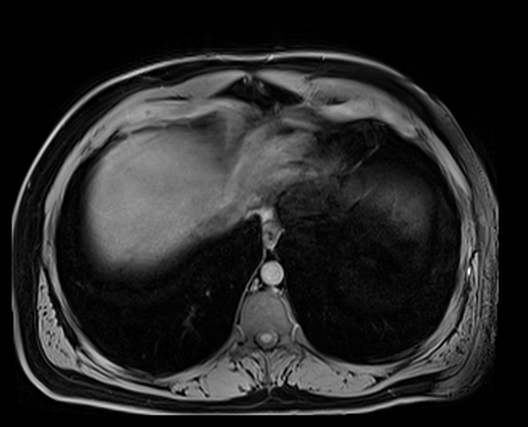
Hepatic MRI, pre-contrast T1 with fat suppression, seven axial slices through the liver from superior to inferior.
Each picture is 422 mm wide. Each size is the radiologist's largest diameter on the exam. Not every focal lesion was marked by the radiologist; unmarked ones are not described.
Image 1 of 7
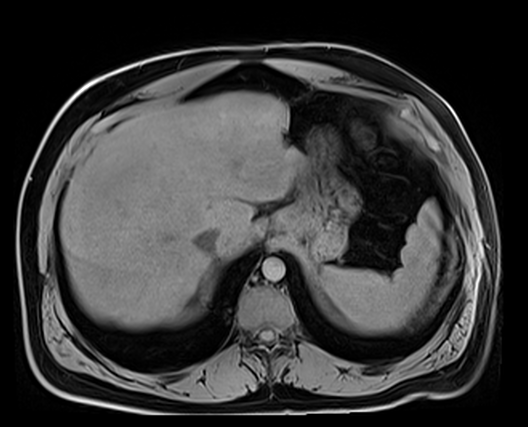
Image 2 of 7
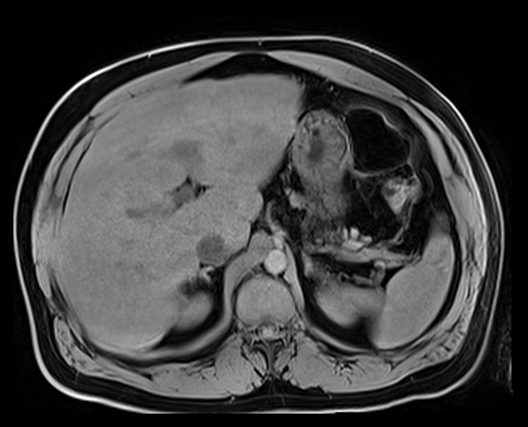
Image 3 of 7
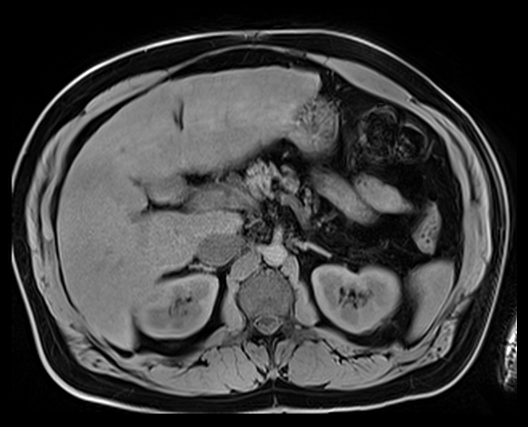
Image 4 of 7
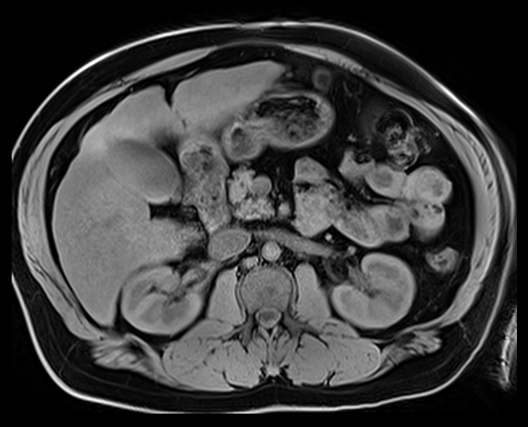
Image 5 of 7
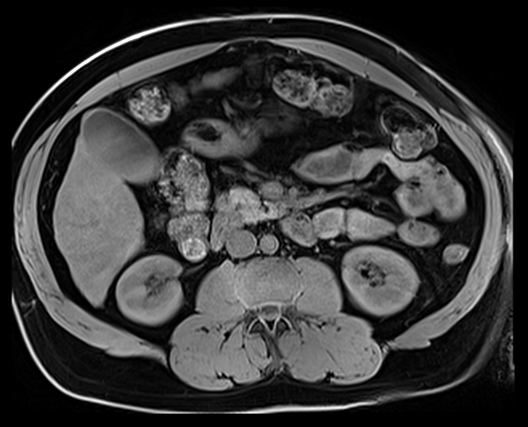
Image 6 of 7
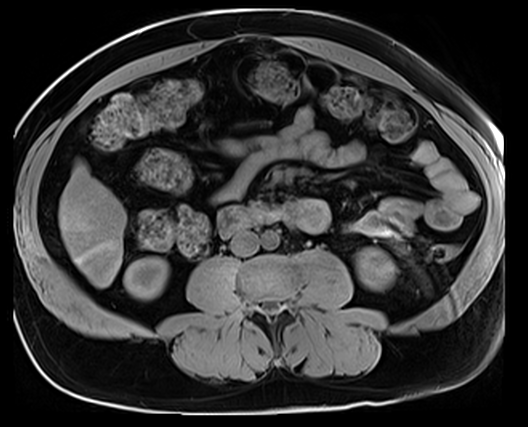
Image 7 of 7
{"impression": "No HCC was found on this exam. The liver is cirrhotic."}